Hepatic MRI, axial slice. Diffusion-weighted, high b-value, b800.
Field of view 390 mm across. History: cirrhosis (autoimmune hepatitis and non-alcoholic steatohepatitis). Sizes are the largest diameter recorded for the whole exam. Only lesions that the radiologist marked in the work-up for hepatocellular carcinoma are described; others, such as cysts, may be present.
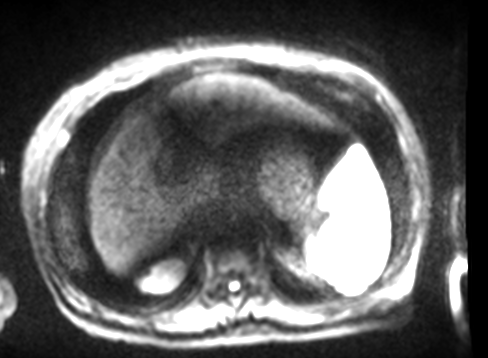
1.8 cm observation in segment 3. It has high signal on high b-value diffusion.
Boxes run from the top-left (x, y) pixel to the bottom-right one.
Bounding box of the observation: (197, 79) to (217, 98). With all sequences, the radiologist's category is LR-5 (definitely HCC). Diagnosed as hepatocellular carcinoma on imaging.